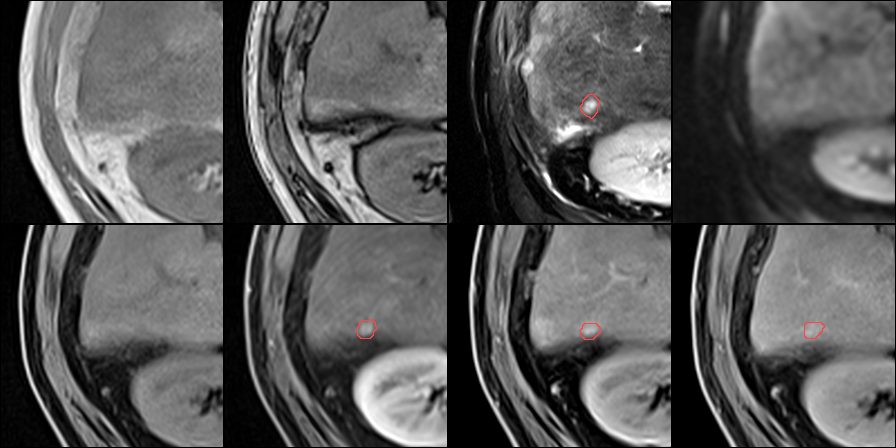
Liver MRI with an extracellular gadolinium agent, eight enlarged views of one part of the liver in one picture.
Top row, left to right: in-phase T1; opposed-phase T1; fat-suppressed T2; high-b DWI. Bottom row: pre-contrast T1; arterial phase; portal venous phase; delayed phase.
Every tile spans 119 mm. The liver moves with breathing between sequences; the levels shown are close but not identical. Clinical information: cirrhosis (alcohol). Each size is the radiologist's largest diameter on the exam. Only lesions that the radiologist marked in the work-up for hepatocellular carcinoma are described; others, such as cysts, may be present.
Reading: A 10 mm segment 6 lesion is seen. It is hyperintense on T2. It is brighter than the liver in the arterial phase. It stays brighter than the liver in the portal venous phase (no washout) and has no enhancing capsule. It stays brighter than the liver in the delayed phase (no washout). It cannot be told from the liver on high b-value diffusion or on pre-contrast T1.
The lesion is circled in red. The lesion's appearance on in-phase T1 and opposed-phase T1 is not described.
IMPRESSION: 10 mm segment 6 lesion. LI-RADS category LR-2 (probably benign). Final label: hemangioma.